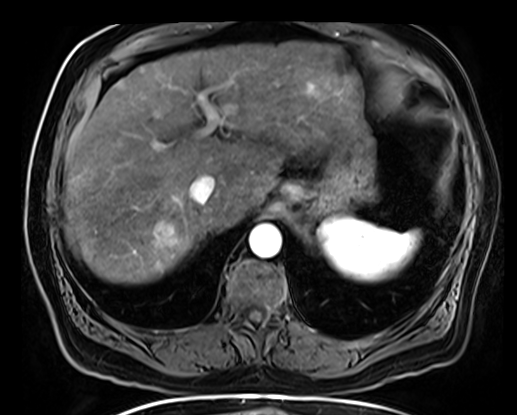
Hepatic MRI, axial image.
T1 fat-sat after contrast, arterial phase.
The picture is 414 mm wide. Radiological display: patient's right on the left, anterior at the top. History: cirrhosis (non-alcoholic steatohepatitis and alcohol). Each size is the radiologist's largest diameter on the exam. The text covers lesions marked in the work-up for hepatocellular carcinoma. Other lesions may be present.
- Findings: Observation of 28 mm in segment 7. It is hyperenhancing in the arterial phase.
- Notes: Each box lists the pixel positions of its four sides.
- Position: The observation lies within left=155, top=221, right=177, bottom=243.
- Impression: Reading of the full exam: LI-RADS LR-5. Tissue diagnosis: well differentiated HCC.